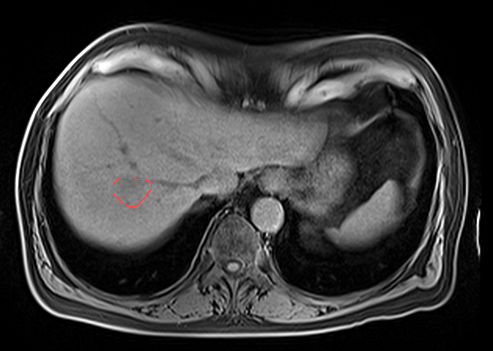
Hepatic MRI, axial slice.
Unenhanced T1 fat-sat.
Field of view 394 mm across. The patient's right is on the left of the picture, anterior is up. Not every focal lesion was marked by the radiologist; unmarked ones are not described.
Findings: This image shows a 30 mm mass in segment 7. It has low signal on pre-contrast T1.
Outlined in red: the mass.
Conclusion: On the whole exam it was read as LI-RADS category LR-5 (definitely HCC). Biopsy: poorly differentiated hepatocellular carcinoma.